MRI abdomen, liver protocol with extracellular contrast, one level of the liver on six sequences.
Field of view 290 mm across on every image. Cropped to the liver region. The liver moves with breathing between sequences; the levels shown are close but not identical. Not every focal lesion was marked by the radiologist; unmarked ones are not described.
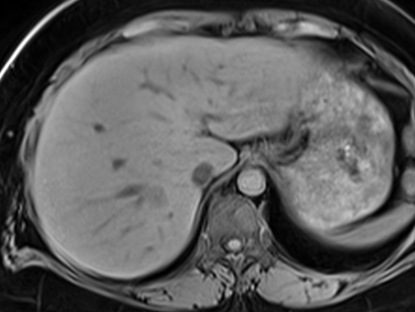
Image 1: Pre-contrast T1 with fat suppression. A lesion of 2.1 cm in segment 7 is hypointense on pre-contrast T1.
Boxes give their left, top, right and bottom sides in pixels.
Position of the lesion: left=146, top=187, right=167, bottom=208.
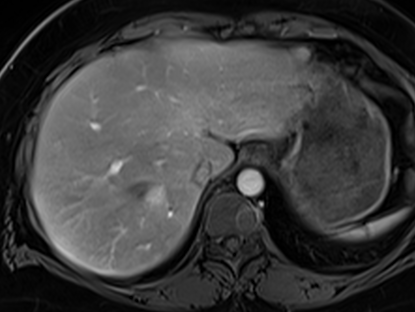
Image 2: Fat-suppressed T1, arterial phase. The lesion shows arterial phase hyperenhancement. Position of the lesion: left=146, top=187, right=166, bottom=207.
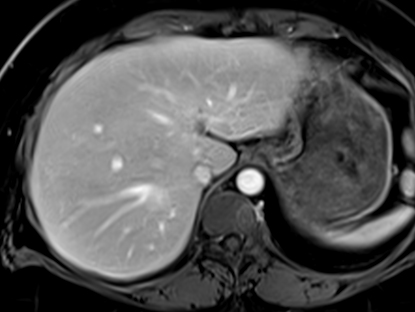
Image 3: Fat-suppressed T1, portal venous phase. The lesion is brighter than the liver in the portal venous phase and has no enhancing capsule. Bounding box of the lesion: left=146, top=189, right=169, bottom=210.
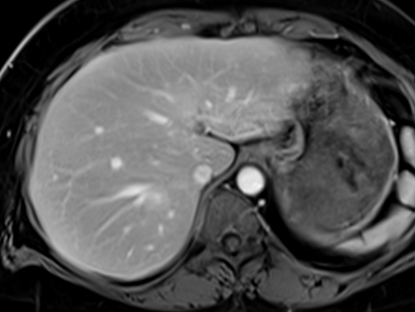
Image 4: T1 fat-sat after contrast, delayed phase. The lesion is brighter than the liver in the delayed phase. Bounding box of the lesion: left=146, top=187, right=168, bottom=210.
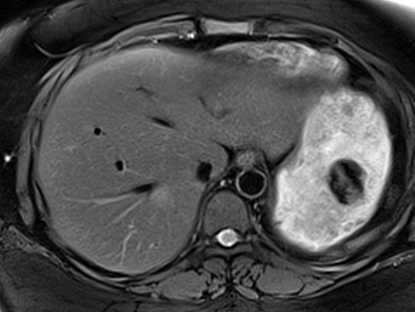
Image 5: T2 with fat suppression. The lesion is mildly hyperintense on T2. Bounding box of the lesion: left=150, top=184, right=168, bottom=206.
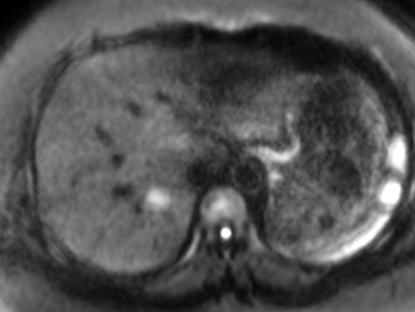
Image 6: Diffusion-weighted, high b-value (b = 800). The lesion is brighter than the liver on high b-value diffusion. Position of the lesion: left=146, top=189, right=167, bottom=209.
Washout was recorded for this lesion but is not obvious on these images. Major LI-RADS features recorded: arterial phase hyperenhancement and washout. LI-RADS LR-5. Biopsy showed well differentiated hepatocellular carcinoma.